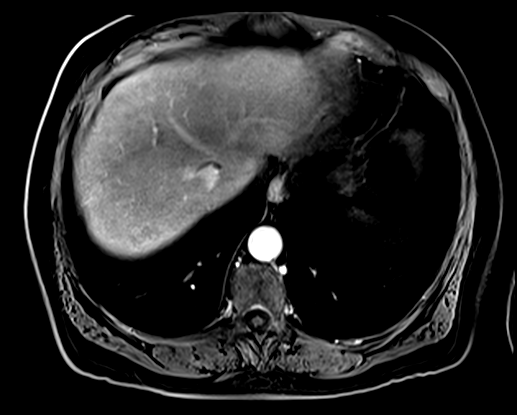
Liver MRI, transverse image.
Fat-suppressed T1, portal venous phase.
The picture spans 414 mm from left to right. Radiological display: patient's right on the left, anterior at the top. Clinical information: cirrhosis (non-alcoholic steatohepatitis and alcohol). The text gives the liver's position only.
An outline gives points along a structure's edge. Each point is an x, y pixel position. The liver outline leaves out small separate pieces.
The liver's border passes through 225,52 288,52 291,54 301,54 317,61 327,62 355,77 365,86 365,95 355,109 338,117 334,122 320,129 314,130 288,153 284,155 266,153 265,164 257,174 232,194 207,209 200,211 191,220 188,227 175,240 156,252 143,257 132,258 122,258 108,252 90,236 84,217 79,209 77,155 90,127 94,123 110,95 113,94 120,84 136,74 143,72 146,69 150,69 156,64 171,61 178,57 200,56 202,54 222,54. Another part of it: 342,169 347,169 352,174 355,184 352,193 340,188 333,181 333,178 338,171.